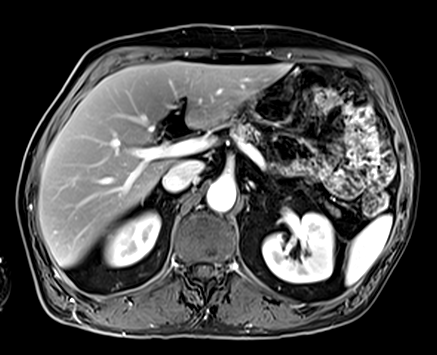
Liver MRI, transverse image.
Portal venous phase T1 with fat suppression.
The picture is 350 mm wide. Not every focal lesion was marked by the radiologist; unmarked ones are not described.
No hepatocellular carcinoma was diagnosed in this patient. No cirrhosis was recorded.
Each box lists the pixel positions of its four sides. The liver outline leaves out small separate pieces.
The liver lies within left=40, top=62, right=292, bottom=265.